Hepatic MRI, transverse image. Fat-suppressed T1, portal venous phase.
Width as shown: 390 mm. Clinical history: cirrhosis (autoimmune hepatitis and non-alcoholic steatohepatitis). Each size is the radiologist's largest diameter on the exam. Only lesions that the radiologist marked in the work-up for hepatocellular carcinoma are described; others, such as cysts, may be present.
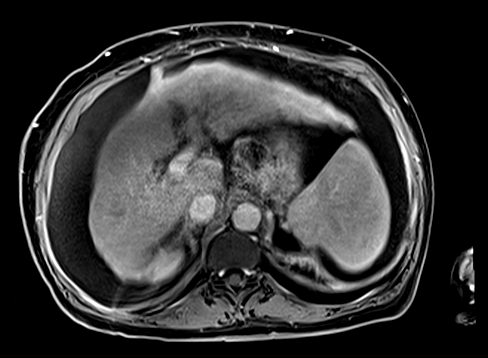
Findings: Nodule of 15 mm in segment VI. It washes out in the portal venous phase and has no enhancing capsule. This slice passes off its center. This image shows an 18 mm nodule in segment III. It is about isointense to the liver in the portal venous phase. It is cut away from its widest part here. Washout in the portal venous phase was recorded for this lesion and is subtle at most on this image.
Summary: Whole exam. The nodule in segment VI: LR-5, HCC by imaging. The nodule in segment III: LR-5, HCC by imaging.